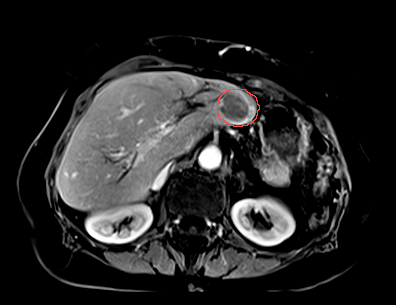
Liver MRI, transverse image.
T1 fat-sat after contrast, portal venous phase.
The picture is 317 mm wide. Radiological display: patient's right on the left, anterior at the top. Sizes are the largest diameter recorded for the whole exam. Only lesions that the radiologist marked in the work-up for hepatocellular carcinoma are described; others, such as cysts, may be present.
- Findings: This image shows a mass of 32 mm in the liver. It washes out in the portal venous phase and is bordered by an enhancing capsule.
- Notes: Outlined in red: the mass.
- Impression: Reading of the full exam: LR-5, definitely HCC. Biopsy: moderately differentiated hepatocellular carcinoma.